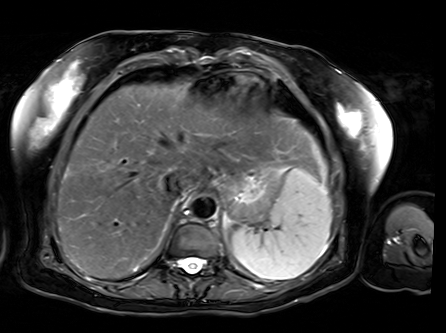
Liver MRI, axial image.
T2 fat-sat.
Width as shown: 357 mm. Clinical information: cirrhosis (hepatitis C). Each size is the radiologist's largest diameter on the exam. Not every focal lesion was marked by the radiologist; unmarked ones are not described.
Reading: Nodule of 12 mm in segment 8. It is slightly brighter than the liver on T2.
Impression: Reading of the full exam: LR-4 (probably HCC). Biopsy showed moderately differentiated hepatocellular carcinoma.